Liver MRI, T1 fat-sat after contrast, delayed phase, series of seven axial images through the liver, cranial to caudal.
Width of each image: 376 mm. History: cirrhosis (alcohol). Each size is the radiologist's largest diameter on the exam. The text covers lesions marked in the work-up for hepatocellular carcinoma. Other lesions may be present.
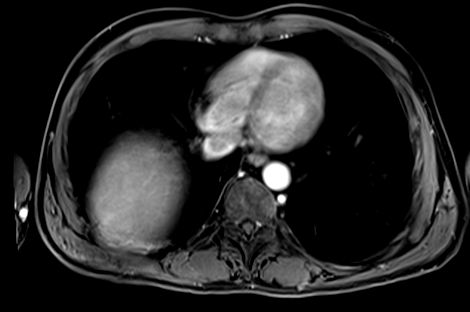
Image 1
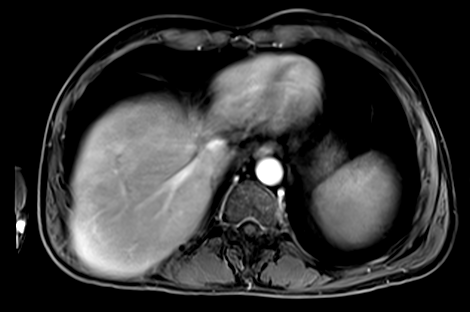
Image 2
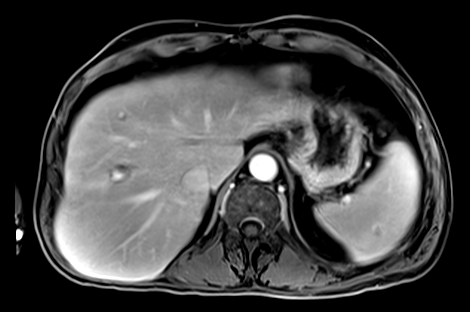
Image 3
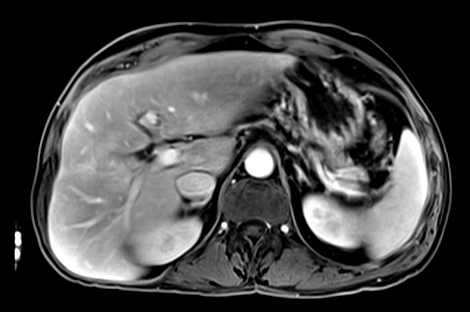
Image 4
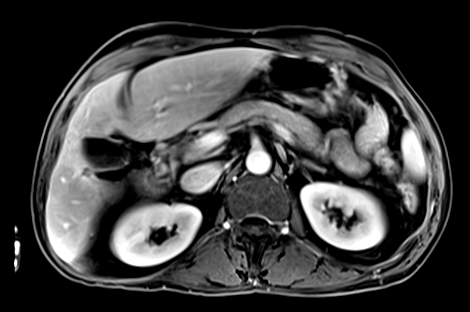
Image 5
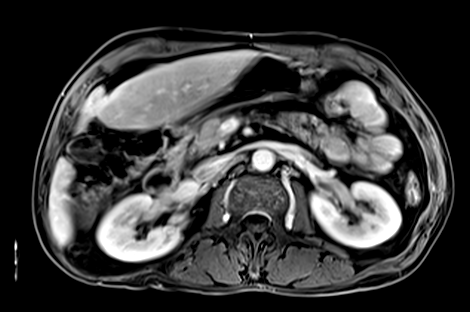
Image 6
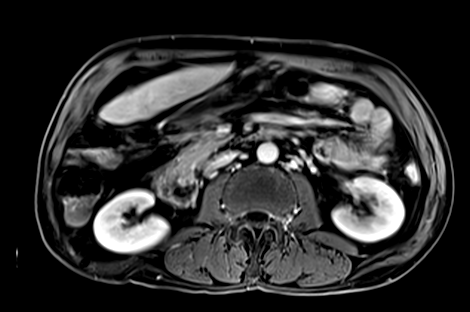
Image 7
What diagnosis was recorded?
No HCC was found on this exam.